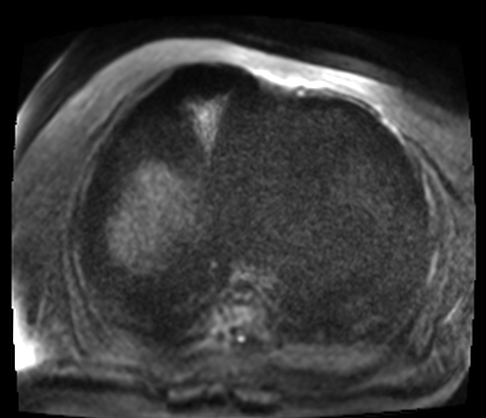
MRI of the liver, diffusion-weighted, high b-value, b800, series of seven axial images through the liver, cranial to caudal.
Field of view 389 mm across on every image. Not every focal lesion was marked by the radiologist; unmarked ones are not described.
Image 1
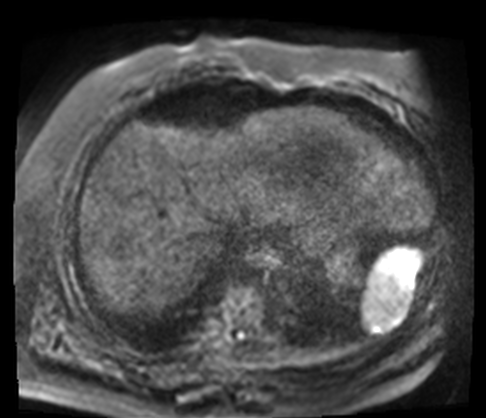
Image 2
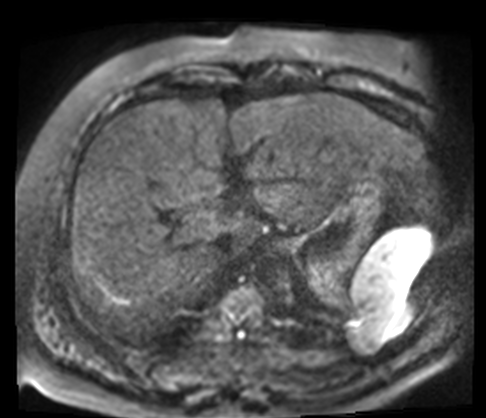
Image 3
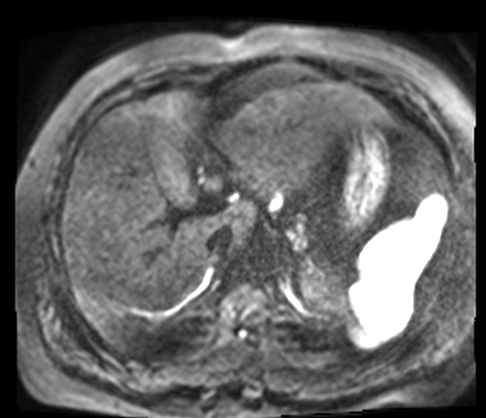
Image 4
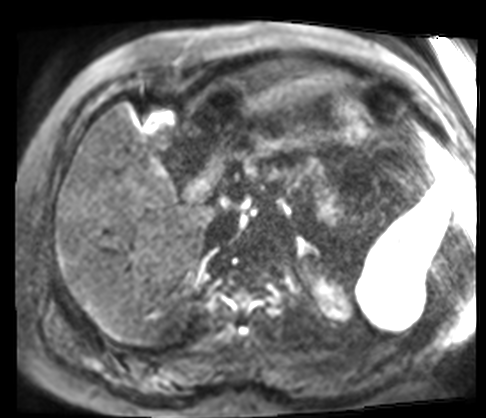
Image 5
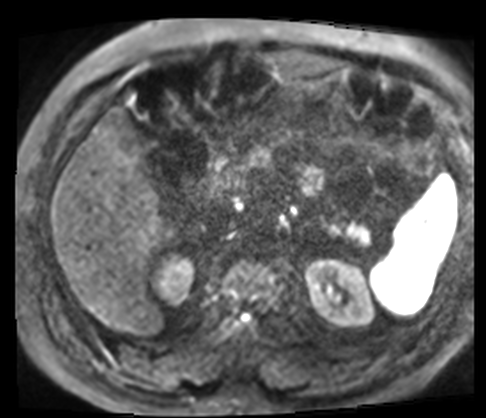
Image 6
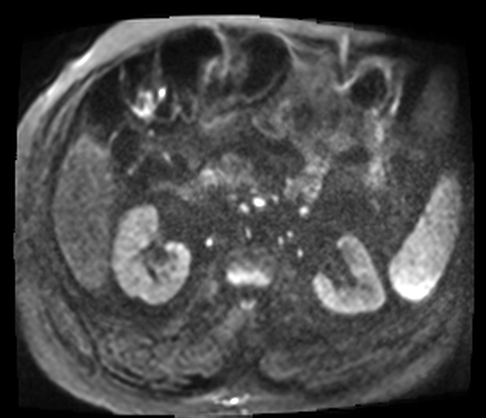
Image 7
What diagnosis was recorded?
No HCC was found on this exam. No cirrhosis was recorded.